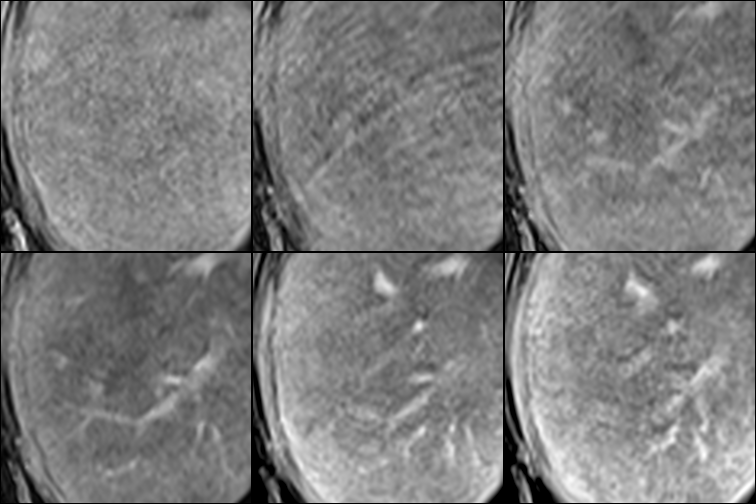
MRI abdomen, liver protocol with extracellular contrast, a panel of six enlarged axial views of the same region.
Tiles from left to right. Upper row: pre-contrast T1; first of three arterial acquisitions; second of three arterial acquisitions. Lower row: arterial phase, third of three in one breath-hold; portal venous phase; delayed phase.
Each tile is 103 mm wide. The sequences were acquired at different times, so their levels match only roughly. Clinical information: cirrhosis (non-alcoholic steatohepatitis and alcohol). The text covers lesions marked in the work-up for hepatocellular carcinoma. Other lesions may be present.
FINDINGS: This image shows a 12 mm segment 7 lesion. It shows arterial phase hyperenhancement. It cannot be told from the liver on pre-contrast T1, in the portal venous phase or in the delayed phase. It is small, is seen only after contrast and enhances in the arterial phase without washout, which fits nodule-like arterial phase hyperenhancement (NAPH).
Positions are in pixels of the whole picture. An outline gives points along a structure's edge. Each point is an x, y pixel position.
On the third arterial phase tile, the outline of the lesion runs through (88, 382) (97, 382) (103, 387) (103, 396) (89, 393) (86, 389).
Summary: Lesion of 12 mm in segment 7. Major LI-RADS features recorded: arterial phase hyperenhancement. LR-3 (intermediate probability of malignancy). The radiologist's working diagnosis was a dysplastic nodule.